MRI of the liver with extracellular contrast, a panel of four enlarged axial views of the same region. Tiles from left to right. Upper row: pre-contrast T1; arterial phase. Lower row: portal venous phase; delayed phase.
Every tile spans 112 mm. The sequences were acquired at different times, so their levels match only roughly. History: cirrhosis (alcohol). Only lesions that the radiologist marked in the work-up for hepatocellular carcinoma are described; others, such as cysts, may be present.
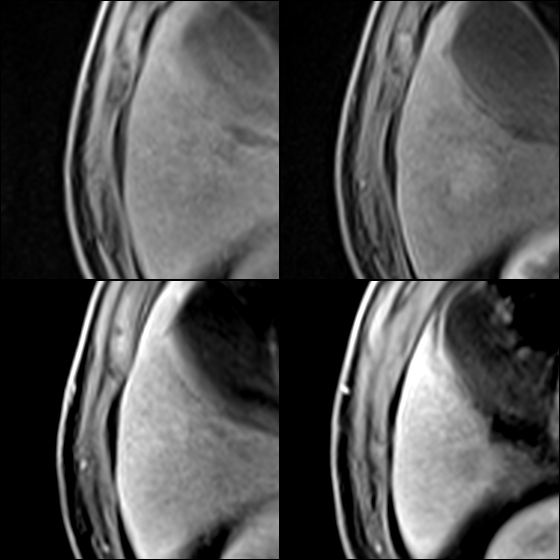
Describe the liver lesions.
A mass of 3.0 cm in segment 5 is seen. It is about isointense to the liver on pre-contrast T1. It is hyperenhancing in the arterial phase. It is darker than the liver in the delayed phase (washout). It is cut away from its widest part on these views.
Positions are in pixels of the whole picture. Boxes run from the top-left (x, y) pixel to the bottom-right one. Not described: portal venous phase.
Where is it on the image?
On the pre-contrast T1 tile, the mass lies within (170, 153) to (211, 193).
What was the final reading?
3.0 cm mass in segment 5. LI-RADS category LR-5 (definitely HCC). HCC by imaging criteria.